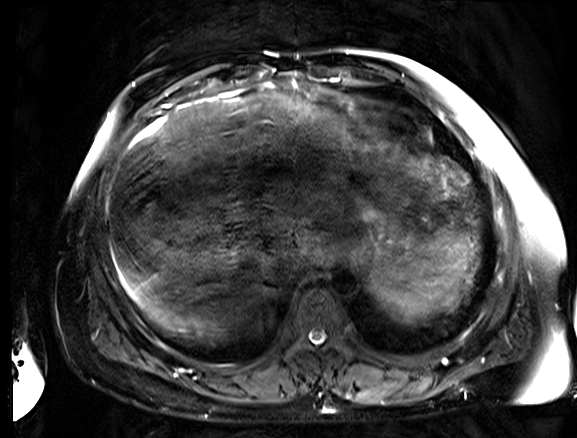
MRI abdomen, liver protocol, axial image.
T2 with fat suppression.
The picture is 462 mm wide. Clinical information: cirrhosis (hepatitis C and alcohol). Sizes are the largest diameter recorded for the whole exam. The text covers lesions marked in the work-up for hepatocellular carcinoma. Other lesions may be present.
Conclusion: No HCC was found on this exam.